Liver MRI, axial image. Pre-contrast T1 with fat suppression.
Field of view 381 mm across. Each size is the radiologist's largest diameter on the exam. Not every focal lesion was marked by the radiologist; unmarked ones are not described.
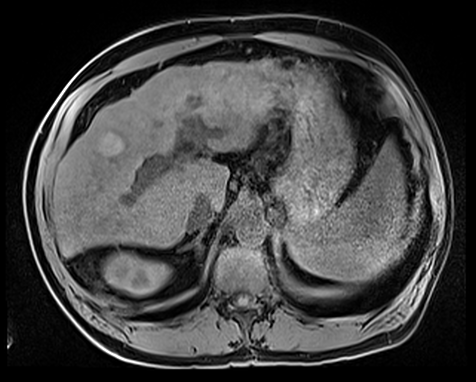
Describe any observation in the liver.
This image shows a lesion of 28 mm in segment 8. It is hyperintense on pre-contrast T1.
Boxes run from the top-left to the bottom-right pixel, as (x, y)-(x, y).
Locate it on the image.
Position of the lesion: (98, 132)-(123, 156).